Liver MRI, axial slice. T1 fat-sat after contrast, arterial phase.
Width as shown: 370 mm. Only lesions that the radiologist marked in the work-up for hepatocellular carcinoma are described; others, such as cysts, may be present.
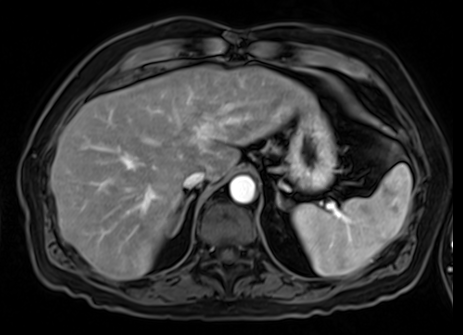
Reading: A lesion in segments II and IV is seen. It enhances more than the liver in the arterial phase.
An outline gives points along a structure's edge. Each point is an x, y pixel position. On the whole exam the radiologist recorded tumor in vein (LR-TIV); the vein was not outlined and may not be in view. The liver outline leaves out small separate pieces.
Conclusion: Biopsy showed well differentiated hepatocellular carcinoma.
The liver's border passes through 219,68 249,68 268,71 295,85 295,90 290,99 281,127 268,138 245,143 240,153 239,162 234,168 226,174 209,178 193,186 185,194 173,223 154,253 151,272 143,280 137,282 118,282 101,275 95,271 69,243 59,227 52,207 52,165 64,126 73,115 88,105 92,100 108,92 125,89 153,79 167,77 183,71.